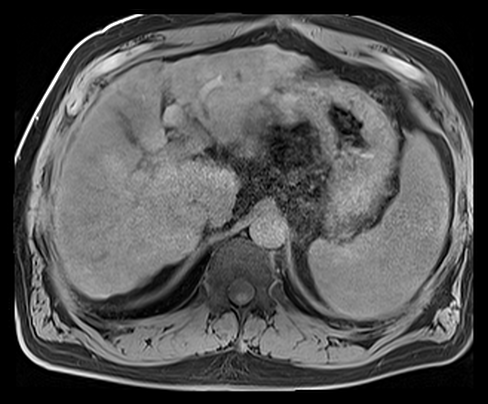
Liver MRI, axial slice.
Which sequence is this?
Unenhanced T1 fat-sat.
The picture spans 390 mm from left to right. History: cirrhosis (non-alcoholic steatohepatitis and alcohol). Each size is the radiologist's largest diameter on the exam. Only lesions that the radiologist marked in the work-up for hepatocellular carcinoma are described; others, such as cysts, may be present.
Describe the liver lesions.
This image shows an 18 mm lesion in segment 5. It is hyperintense on pre-contrast T1.
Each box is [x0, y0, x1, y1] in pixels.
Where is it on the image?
Position of the lesion: [104, 157, 120, 171].